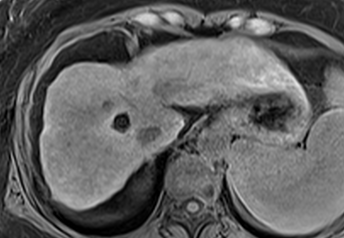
Liver MRI with extracellular contrast, four axial images at one level of the liver.
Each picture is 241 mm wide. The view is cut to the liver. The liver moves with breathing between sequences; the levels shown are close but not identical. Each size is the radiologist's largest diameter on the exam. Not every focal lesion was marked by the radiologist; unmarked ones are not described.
(1/4) Pre-contrast T1 with fat suppression. The 11 mm lesion in segment VIII cannot be told from the liver on pre-contrast T1.
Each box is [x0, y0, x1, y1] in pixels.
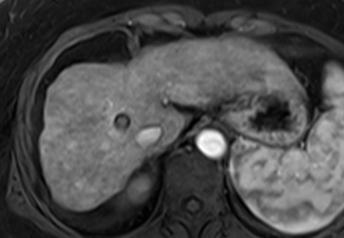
(2/4) T1 fat-sat after contrast, arterial phase. The lesion enhances more than the liver in the arterial phase. Bounding box of the lesion: [75, 181, 82, 188].
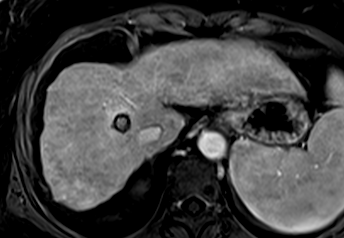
(3/4) T1 fat-sat after contrast, portal venous phase. The lesion remains hyperintense to the liver in the portal venous phase without washout and has no enhancing capsule. The lesion lies within [75, 181, 84, 187].
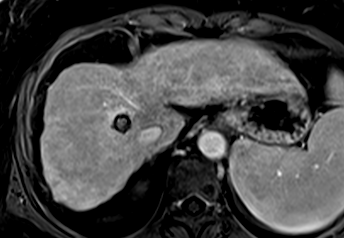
(4/4) Fat-suppressed T1, delayed phase. The lesion shows no washout in the delayed phase. The lesion lies within [78, 178, 86, 188].
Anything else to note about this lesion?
Seen only after contrast and without washout or capsule, it fits nodule-like arterial phase hyperenhancement (NAPH). These views pass off its widest part.
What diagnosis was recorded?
11 mm lesion in segment VIII. Major LI-RADS features recorded: arterial phase hyperenhancement. LR-3, intermediate probability of malignancy. The radiologist's working diagnosis was a dysplastic nodule.